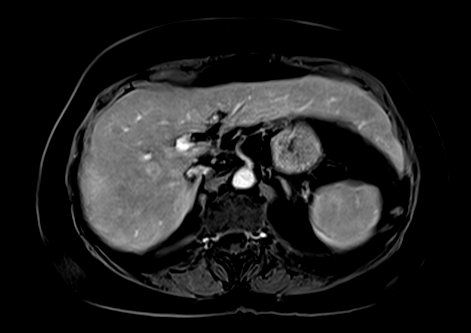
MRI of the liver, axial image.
T1 fat-sat after contrast, portal venous phase.
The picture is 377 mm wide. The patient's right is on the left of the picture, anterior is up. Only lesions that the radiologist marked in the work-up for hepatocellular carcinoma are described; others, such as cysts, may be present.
Findings: There is a lesion of 16 mm in segment VIII. It does not wash out in the portal venous phase. The radiologist also recorded an enhancing capsule in the portal venous phase.
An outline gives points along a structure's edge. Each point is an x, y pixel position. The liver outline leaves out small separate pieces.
Summary: Recorded diagnosis: HCC.
Liver outline: 312,78 322,78 356,90 383,114 387,120 390,136 399,149 402,169 398,173 394,170 385,149 359,126 313,114 288,114 274,119 230,126 228,120 219,111 212,111 208,115 206,125 203,128 188,131 178,137 172,144 181,155 191,158 181,173 184,182 189,186 200,176 199,185 191,205 181,215 173,229 147,248 126,249 113,245 92,227 83,198 84,169 87,154 99,120 125,97 136,93 149,92 217,92 230,87 266,86 286,81 310,80.